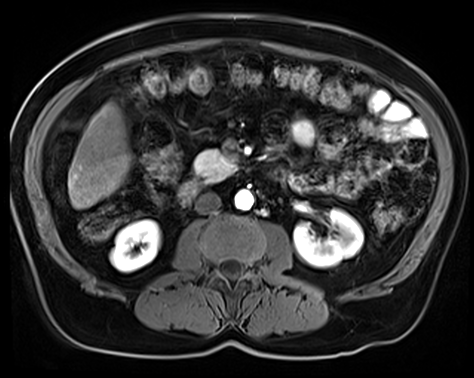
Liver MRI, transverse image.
Arterial phase T1 with fat suppression.
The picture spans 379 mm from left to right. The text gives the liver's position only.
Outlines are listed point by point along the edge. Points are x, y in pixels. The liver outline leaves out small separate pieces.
The outline of the liver runs through (105, 108) (112, 108) (116, 112) (119, 120) (120, 136) (126, 151) (126, 171) (110, 190) (103, 192) (90, 199) (85, 204) (80, 205) (72, 196) (72, 168) (93, 123).